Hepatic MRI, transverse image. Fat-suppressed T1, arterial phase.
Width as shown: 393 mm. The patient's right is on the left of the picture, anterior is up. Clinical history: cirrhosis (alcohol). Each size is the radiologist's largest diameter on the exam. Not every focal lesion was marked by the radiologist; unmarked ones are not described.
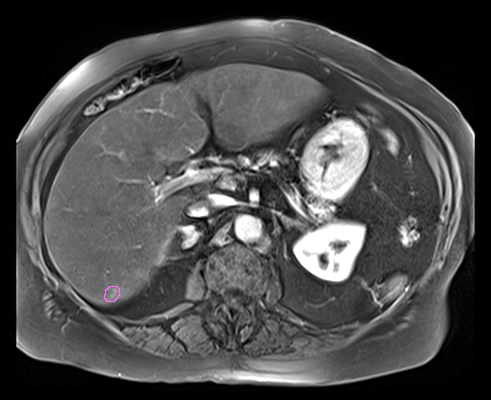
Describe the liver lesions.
There is a 16 mm lesion in segment 7. It is hyperenhancing in the arterial phase. It is cut away from its widest part here.
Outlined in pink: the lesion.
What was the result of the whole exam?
Reading of the full exam: LR-5, definitely HCC. Diagnosed as hepatocellular carcinoma on imaging.